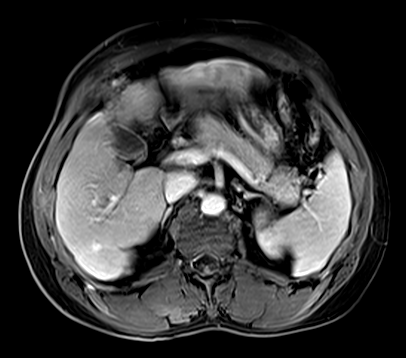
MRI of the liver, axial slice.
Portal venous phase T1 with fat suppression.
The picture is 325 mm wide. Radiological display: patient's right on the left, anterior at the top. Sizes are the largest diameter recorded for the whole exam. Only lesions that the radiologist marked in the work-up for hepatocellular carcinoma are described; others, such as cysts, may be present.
{"impression": "This patient had no HCC. The liver is cirrhotic."}